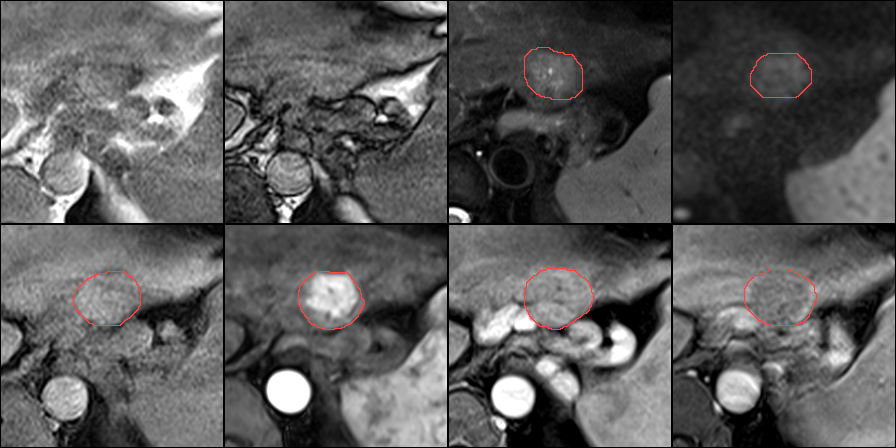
MRI of the liver with gadolinium, a panel of eight enlarged axial views of the same region.
Top row, left to right: in-phase T1; opposed-phase T1; fat-suppressed T2; high-b DWI. Bottom row: pre-contrast T1; arterial phase; portal venous phase; delayed phase.
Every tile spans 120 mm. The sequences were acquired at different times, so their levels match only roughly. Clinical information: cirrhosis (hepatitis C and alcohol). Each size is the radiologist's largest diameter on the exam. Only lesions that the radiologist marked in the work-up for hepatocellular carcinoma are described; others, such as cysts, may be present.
Reading: There is an observation of 37 mm in segment 2. It is brighter than the liver on T2. It is brighter than the liver on high b-value diffusion. It has nearly the same signal as the liver on pre-contrast T1. It shows arterial phase hyperenhancement. It is brighter than the liver in the portal venous phase and has no enhancing capsule. It is about isointense to the liver in the delayed phase. Washout was recorded for this lesion and is subtle at most on these views.
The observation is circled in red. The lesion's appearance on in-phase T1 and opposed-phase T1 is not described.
Conclusion: Observation of 37 mm in segment 2. LI-RADS category LR-5 (definitely HCC). HCC by imaging criteria.